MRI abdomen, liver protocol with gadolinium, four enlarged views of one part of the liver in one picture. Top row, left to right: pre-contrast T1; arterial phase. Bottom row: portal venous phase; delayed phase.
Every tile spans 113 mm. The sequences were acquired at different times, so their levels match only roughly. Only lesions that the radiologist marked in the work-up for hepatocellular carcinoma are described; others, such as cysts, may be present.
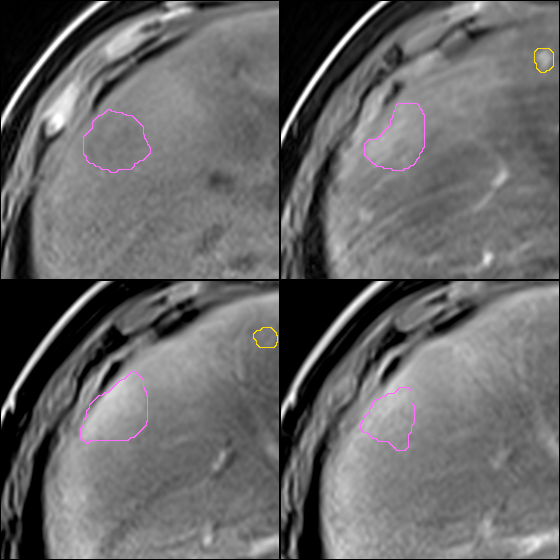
FINDINGS: This image shows a lesion of 35 mm in segment VIII. It is about isointense to the liver on pre-contrast T1. It enhances more than the liver in the arterial phase. It is brighter than the liver in the portal venous phase and has no enhancing capsule. It is brighter than the liver in the delayed phase. The radiologist also recorded washout, which is hard to see on these views. It is cut away from its widest part on these views.
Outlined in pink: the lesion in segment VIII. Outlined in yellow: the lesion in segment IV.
Summary: 35 mm lesion in segment VIII. Major features: arterial phase hyperenhancement and washout. Further features on the exam: fat in the lesion. LR-5 (definitely HCC). Biopsy: well differentiated hepatocellular carcinoma. Another marked finding is a lesion of 9 mm in segment IV (LR-4, presumed dysplastic nodule).